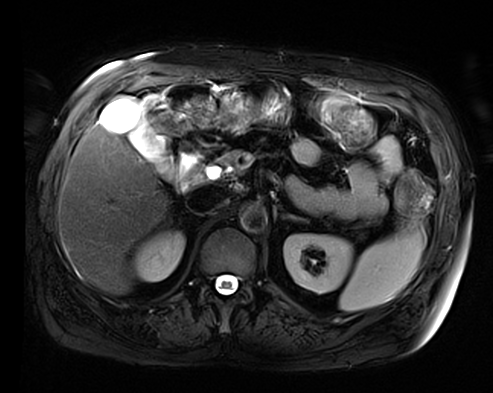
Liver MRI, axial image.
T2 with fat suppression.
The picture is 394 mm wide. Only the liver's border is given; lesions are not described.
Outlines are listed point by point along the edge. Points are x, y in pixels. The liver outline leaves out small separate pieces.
Liver outline: (97, 126) (109, 138) (120, 138) (131, 153) (146, 164) (151, 175) (163, 190) (168, 203) (165, 214) (140, 233) (134, 243) (125, 268) (126, 276) (131, 286) (131, 289) (128, 292) (106, 289) (89, 280) (71, 258) (60, 231) (60, 214) (62, 211) (65, 185) (67, 183) (68, 175) (77, 155).